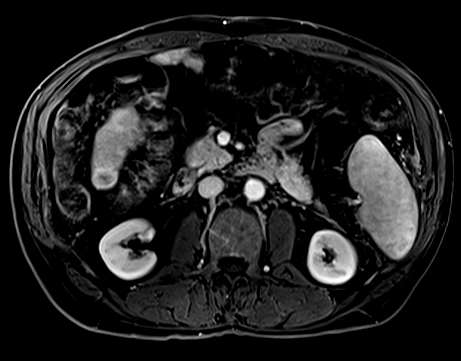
MRI abdomen, liver protocol, transverse image.
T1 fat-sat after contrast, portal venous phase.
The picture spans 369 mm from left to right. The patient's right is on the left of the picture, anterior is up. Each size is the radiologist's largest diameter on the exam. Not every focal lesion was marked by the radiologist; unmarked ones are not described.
Lesion of 2.3 cm in segment VI. It is darker than the liver in the portal venous phase (washout) and has an enhancing capsule.
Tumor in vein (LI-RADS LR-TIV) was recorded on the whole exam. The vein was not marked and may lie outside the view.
Recorded diagnosis: HCC.